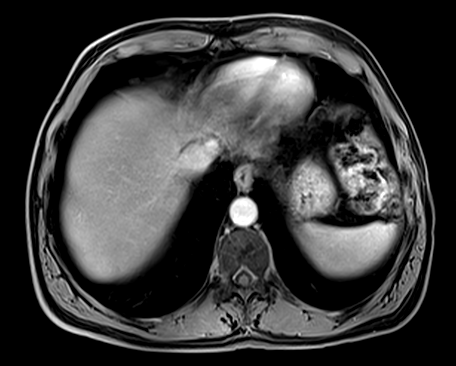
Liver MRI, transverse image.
T1 fat-sat after contrast, portal venous phase.
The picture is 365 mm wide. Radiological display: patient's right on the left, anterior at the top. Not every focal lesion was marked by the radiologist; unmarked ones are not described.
- Impression: No hepatocellular carcinoma was diagnosed in this patient. Chronic liver disease without cirrhosis.
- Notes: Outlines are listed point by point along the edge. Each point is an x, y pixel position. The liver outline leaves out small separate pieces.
The outline of the liver runs through 170,80 187,80 206,84 208,86 219,87 243,96 249,101 271,108 276,114 276,135 269,151 261,159 243,159 228,156 224,152 220,143 214,137 196,138 192,140 175,160 175,163 179,169 185,173 189,173 193,181 188,190 184,205 166,235 153,249 153,251 128,270 105,279 98,278 81,266 68,241 63,227 62,197 63,190 65,188 66,168 68,166 69,157 78,135 96,113 104,99 109,98 128,87 136,86 138,84 148,83 150,81.